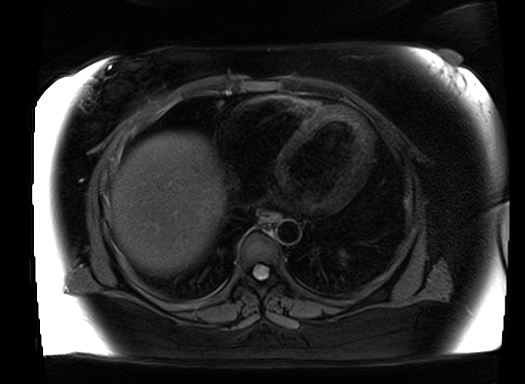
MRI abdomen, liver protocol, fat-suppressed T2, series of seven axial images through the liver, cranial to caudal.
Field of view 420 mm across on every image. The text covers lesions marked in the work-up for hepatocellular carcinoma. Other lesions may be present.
Image 1 of 7
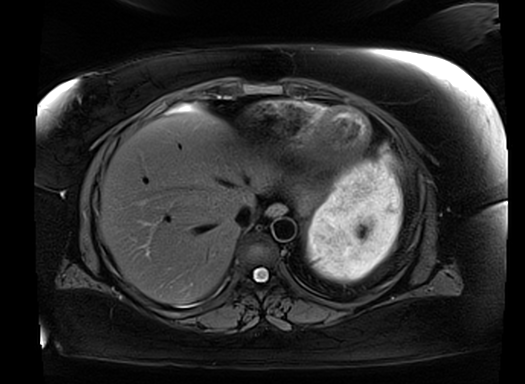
Image 2 of 7
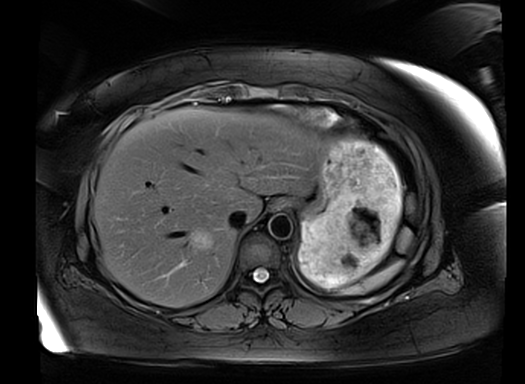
Image 3 of 7: A 21 mm segment 7 nodule is hyperintense on T2.
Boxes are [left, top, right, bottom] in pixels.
Bounding box of the nodule in segment 7: [190, 227, 213, 249].
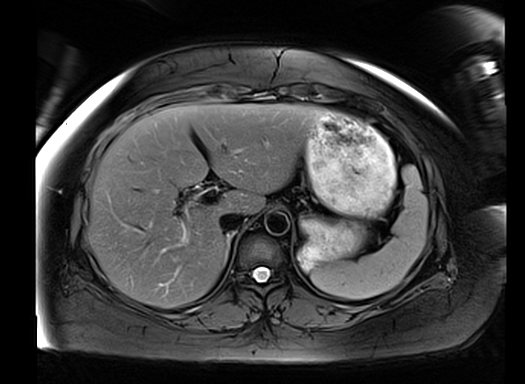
Image 4 of 7
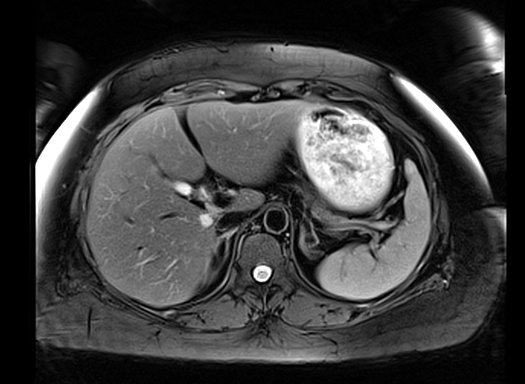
Image 5 of 7: A nodule of 14 mm in segment 5 has high signal on T2. The nodule in segment 5 lies within [199, 215, 211, 226].
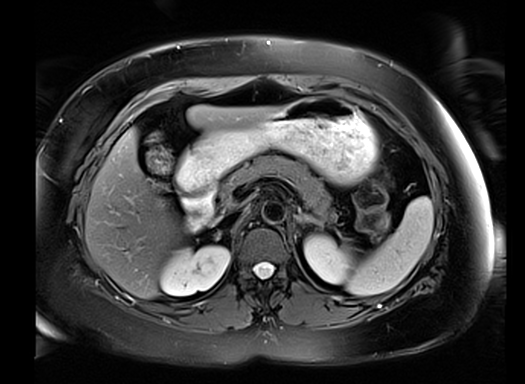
Image 6 of 7
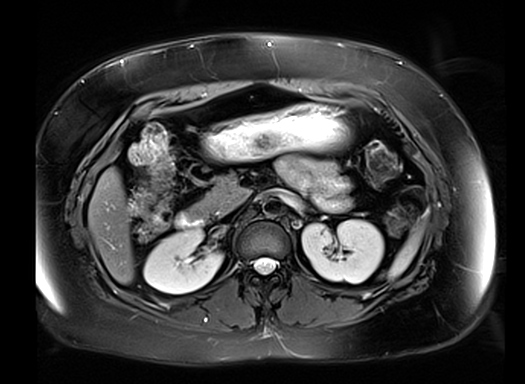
Image 7 of 7
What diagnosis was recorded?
Marked on the whole exam (two): 21 mm segment 7 nodule, LR-5, biopsy-proven HCC; nodule of 14 mm in segment 5, LR-2, hemangioma. Recorded pattern: single tumor; Barcelona criteria: early stage. No cirrhosis was recorded. Background liver as recorded for the exam: no cirrhotic distortion.